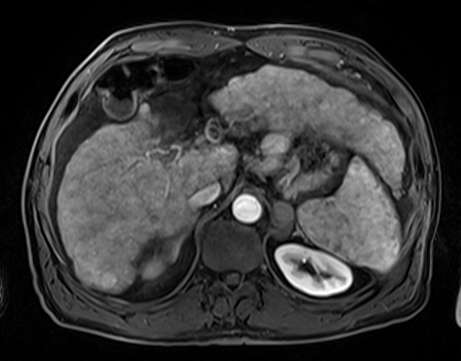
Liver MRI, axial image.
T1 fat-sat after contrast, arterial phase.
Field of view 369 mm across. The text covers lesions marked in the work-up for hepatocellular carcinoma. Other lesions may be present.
- Findings: A 1.6 cm segment 7 lesion is seen. It is hyperintense in the arterial phase.
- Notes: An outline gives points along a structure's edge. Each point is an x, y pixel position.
- Position: Outline of the lesion: (105, 272) (111, 272) (116, 278) (111, 289) (106, 289) (101, 285) (101, 277).